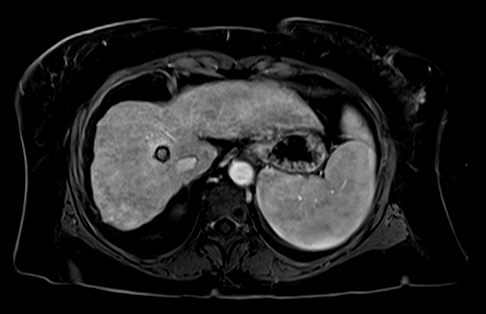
MRI of the liver, axial image.
Portal venous phase T1 with fat suppression.
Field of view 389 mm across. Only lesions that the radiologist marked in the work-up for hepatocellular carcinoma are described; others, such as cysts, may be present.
- Findings: This image shows an observation of 11 mm in segment VIII. It stays brighter than the liver in the portal venous phase (no washout) and has no enhancing capsule. This slice passes off its center.
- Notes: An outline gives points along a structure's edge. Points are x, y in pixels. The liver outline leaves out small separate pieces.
- Impression: Reading of the full exam: LR-3 (intermediate probability of malignancy). Recorded as a presumed dysplastic nodule; not diagnosed as HCC.
The liver's border passes through 223,81 274,81 278,89 289,90 300,98 301,101 315,114 324,131 323,132 319,128 310,125 271,125 265,128 263,132 254,132 252,134 239,135 237,137 215,137 213,135 207,135 204,132 199,132 196,135 196,138 211,145 214,149 212,158 194,177 180,184 169,195 155,215 135,227 120,226 102,218 99,208 95,202 95,189 92,183 92,163 96,157 95,141 98,133 98,127 105,114 128,102 155,104 160,108 166,108 176,99 191,90 209,86 211,84 221,83.